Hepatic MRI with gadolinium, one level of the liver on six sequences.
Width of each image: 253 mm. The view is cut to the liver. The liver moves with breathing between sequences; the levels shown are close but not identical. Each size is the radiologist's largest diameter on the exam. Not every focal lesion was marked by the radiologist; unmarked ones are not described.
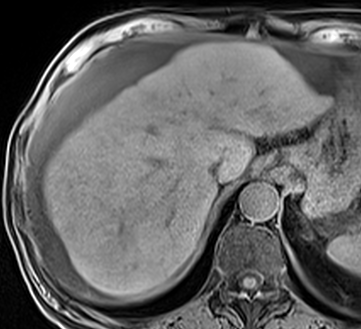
(1/6) Unenhanced T1 fat-sat.
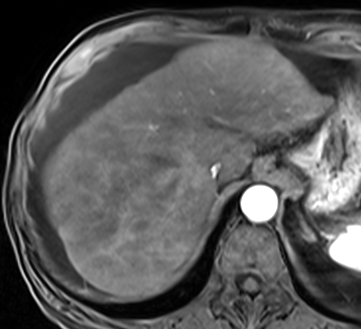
(2/6) T1 fat-sat after contrast, arterial phase.
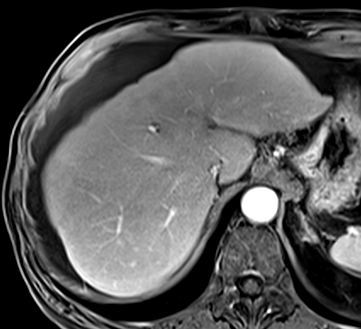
(3/6) T1 fat-sat after contrast, portal venous phase.
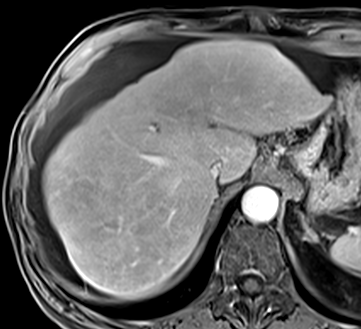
(4/6) T1 fat-sat after contrast, delayed phase.
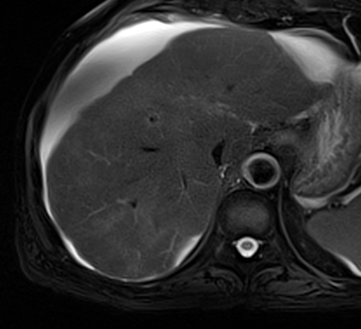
(5/6) T2 with fat suppression.
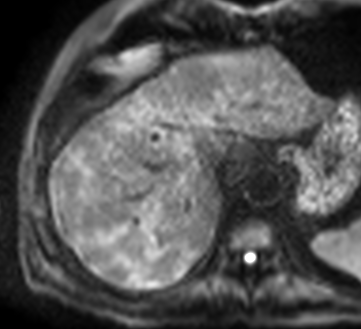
(6/6) DWI at high b-value, b800.
This patient had no HCC. Known cirrhosis.